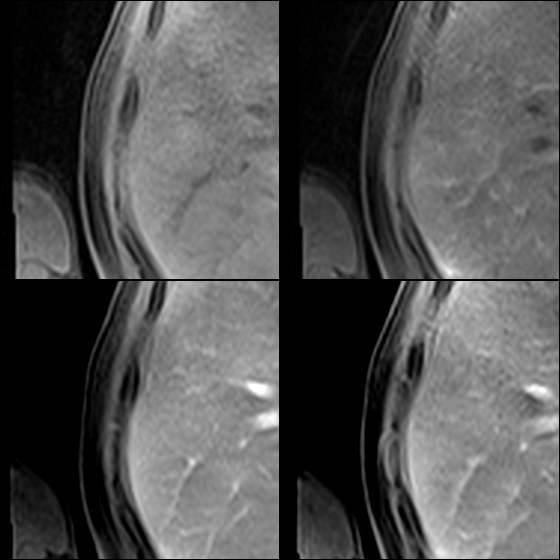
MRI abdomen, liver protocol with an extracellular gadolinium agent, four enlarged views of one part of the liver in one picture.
Tiles from left to right. Upper row: pre-contrast T1; arterial phase. Lower row: portal venous phase; delayed phase.
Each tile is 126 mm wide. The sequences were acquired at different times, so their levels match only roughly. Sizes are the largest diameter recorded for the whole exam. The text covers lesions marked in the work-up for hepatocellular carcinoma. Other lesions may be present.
Conclusion: This patient had no HCC. Background: cirrhosis.